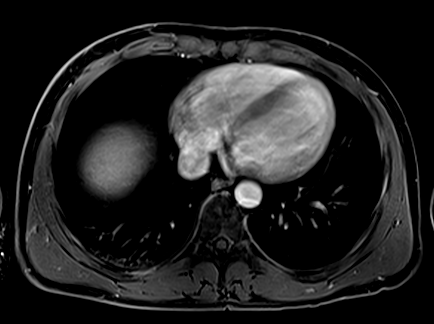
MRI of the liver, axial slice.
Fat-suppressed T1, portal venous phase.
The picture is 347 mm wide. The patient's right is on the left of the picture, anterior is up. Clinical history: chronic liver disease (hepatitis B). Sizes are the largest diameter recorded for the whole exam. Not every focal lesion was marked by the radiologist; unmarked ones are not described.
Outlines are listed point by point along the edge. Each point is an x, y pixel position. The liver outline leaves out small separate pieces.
Liver outline: 116,127 134,129 141,135 145,149 145,158 144,167 137,180 120,193 111,193 96,187 86,177 84,173 84,160 90,145 100,135.